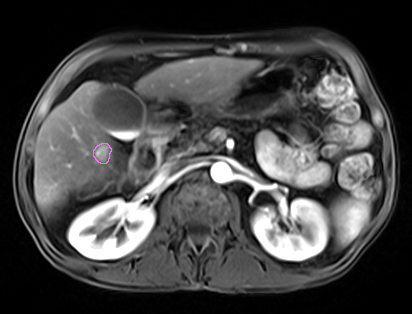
Liver MRI, axial slice.
Arterial phase T1 with fat suppression.
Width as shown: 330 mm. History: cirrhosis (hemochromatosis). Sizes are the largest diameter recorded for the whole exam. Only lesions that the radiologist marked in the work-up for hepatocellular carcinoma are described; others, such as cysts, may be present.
This image shows a lesion of 1.5 cm in segment 5. It enhances more than the liver in the arterial phase.
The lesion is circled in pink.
With all sequences, the radiologist's category is LR-4 (probably HCC). Biopsy showed moderately differentiated hepatocellular carcinoma.